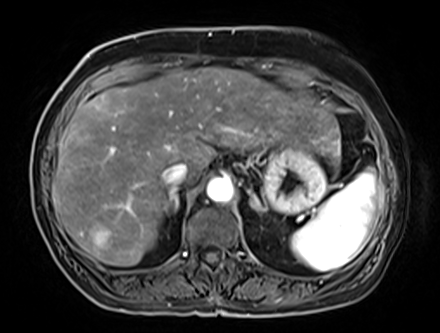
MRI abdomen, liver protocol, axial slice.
Fat-suppressed T1, arterial phase.
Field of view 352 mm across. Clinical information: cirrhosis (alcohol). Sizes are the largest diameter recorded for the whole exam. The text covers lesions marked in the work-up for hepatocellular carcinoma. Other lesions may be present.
This image shows a 30 mm segment 7 lesion. It shows arterial phase hyperenhancement.
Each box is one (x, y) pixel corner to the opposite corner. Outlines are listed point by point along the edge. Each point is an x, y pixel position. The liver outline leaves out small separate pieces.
The lesion lies within (91, 222) to (112, 250). Reading of the full exam: LI-RADS category LR-5 (definitely HCC). HCC by imaging criteria.
Liver outline: 186,72 232,72 270,87 296,106 307,110 316,110 325,113 336,127 337,152 334,154 315,144 292,139 271,140 250,147 223,146 212,143 197,135 196,137 203,144 212,148 212,153 189,177 187,176 188,166 185,163 176,163 164,169 161,180 165,196 159,204 157,221 154,229 146,239 138,254 133,259 126,262 112,261 102,258 82,246 69,234 66,230 59,206 57,189 60,168 66,152 68,137 74,127 76,119 88,105 109,93 122,89 132,89 152,85 158,83 164,78 174,77.